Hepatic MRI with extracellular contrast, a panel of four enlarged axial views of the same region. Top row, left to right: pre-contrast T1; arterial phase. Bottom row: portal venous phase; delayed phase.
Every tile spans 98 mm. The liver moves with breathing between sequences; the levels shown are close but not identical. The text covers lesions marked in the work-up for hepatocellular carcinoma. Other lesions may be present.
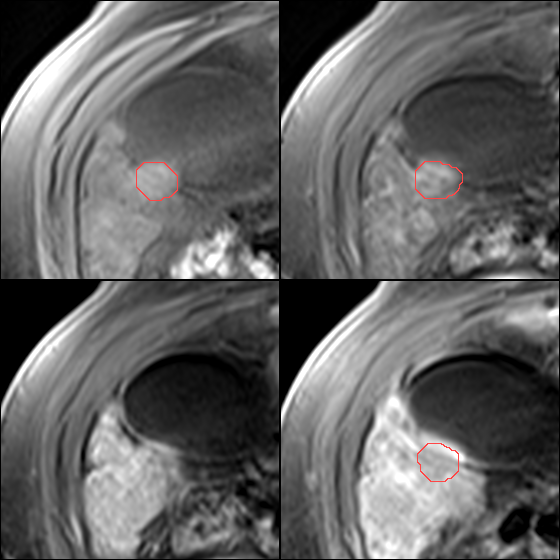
A 1.8 cm segment VI lesion is seen. It can be seen on pre-contrast T1. It can be seen in the arterial phase. It is darker than the liver in the delayed phase (washout). It cannot be told from the liver in the portal venous phase.
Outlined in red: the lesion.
Major features: arterial phase hyperenhancement and washout. LR-5, definitely HCC. Diagnosed as hepatocellular carcinoma on imaging.